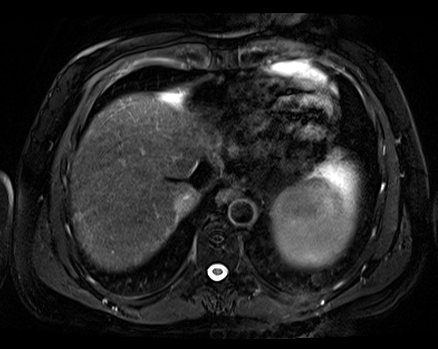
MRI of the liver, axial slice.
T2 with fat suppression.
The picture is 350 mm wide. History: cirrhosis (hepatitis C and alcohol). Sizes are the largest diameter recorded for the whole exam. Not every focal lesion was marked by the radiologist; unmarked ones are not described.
FINDINGS: 32 mm segment 7 observation. It has high signal on T2. It is cut away from its widest part here.
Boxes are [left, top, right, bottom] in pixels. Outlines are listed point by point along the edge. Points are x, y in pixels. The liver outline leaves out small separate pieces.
Bounding box of the observation: [174, 185, 199, 213].
Conclusion: On the whole exam it was read as LI-RADS category LR-5 (definitely HCC). Tissue diagnosis: moderately differentiated HCC.
The outline of the liver runs through 136,94 151,94 179,114 193,114 197,116 202,124 210,129 218,138 218,146 214,152 220,165 216,164 206,156 203,151 201,151 194,166 186,175 160,175 159,178 164,182 185,184 193,187 198,192 198,200 162,240 146,255 128,264 110,267 93,259 91,254 83,245 76,230 72,203 73,173 86,135 102,111 115,102.